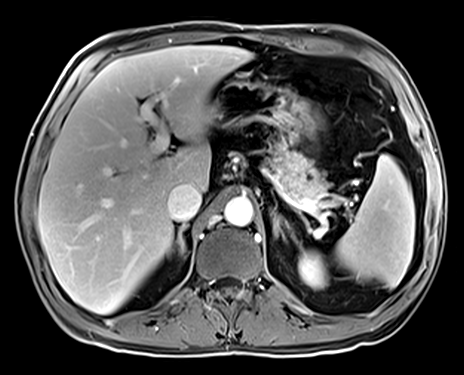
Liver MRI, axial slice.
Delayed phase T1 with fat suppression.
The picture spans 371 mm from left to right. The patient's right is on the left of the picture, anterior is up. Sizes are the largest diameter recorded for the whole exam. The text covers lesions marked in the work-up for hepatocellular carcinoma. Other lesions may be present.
{"impression": "This patient had no HCC. Known cirrhosis."}